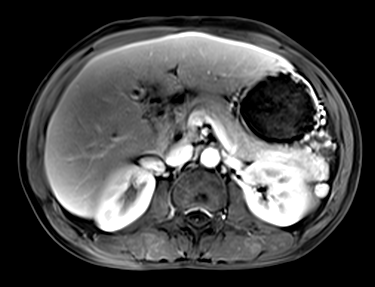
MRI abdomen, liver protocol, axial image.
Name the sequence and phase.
T1 fat-sat after contrast, portal venous phase.
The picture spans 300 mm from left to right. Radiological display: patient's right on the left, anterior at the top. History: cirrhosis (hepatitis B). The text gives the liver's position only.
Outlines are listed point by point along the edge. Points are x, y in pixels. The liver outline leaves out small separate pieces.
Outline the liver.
The outline of the liver runs through (175, 35) (212, 35) (214, 37) (227, 38) (236, 43) (260, 47) (265, 51) (286, 60) (290, 64) (290, 69) (270, 71) (259, 79) (254, 80) (235, 99) (225, 94) (211, 94) (208, 92) (196, 92) (191, 95) (175, 109) (174, 135) (172, 137) (171, 145) (163, 153) (160, 153) (157, 156) (144, 154) (133, 159) (119, 160) (111, 165) (104, 176) (98, 193) (95, 215) (89, 218) (76, 214) (58, 198) (50, 184) (49, 175) (47, 173) (47, 129) (49, 127) (50, 119) (61, 99) (62, 93) (75, 76) (94, 58) (105, 53) (110, 53) (129, 46) (134, 46) (144, 41) (149, 41) (153, 38) (173, 37).